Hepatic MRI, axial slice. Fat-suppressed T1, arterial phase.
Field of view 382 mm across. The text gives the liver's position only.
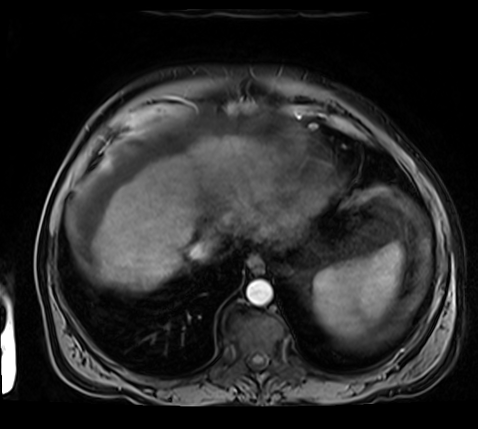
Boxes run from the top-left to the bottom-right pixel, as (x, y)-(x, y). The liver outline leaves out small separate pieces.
The liver lies within (98, 140)-(276, 284).